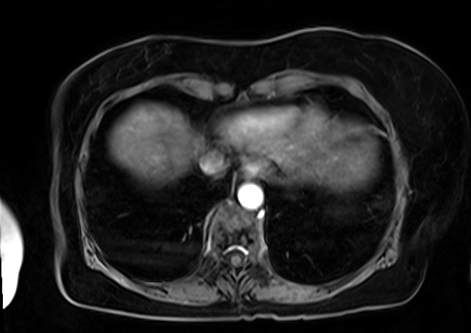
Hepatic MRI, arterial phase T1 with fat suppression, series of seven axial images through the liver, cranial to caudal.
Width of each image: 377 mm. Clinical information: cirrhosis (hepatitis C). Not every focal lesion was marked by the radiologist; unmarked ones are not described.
Image 1
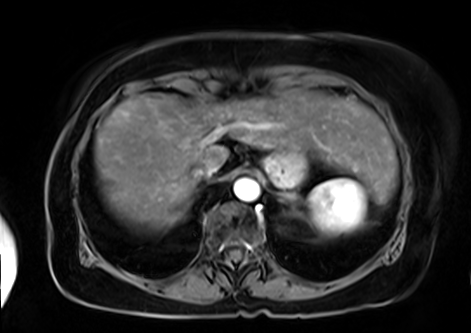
Image 2
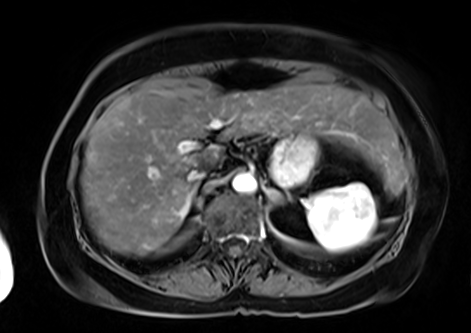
Image 3: A nodule of 16 mm in segment VIII enhances more than the liver in the arterial phase.
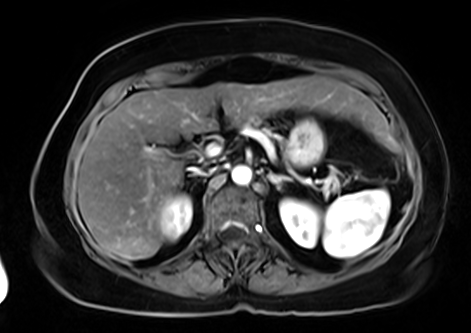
Image 4
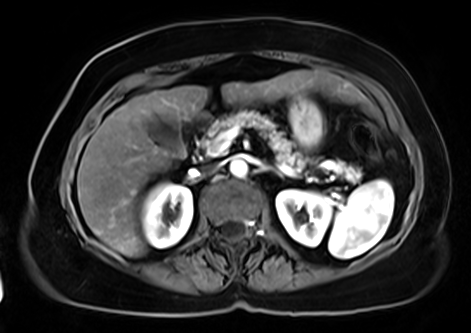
Image 5
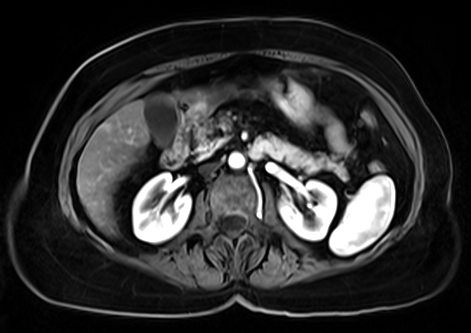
Image 6
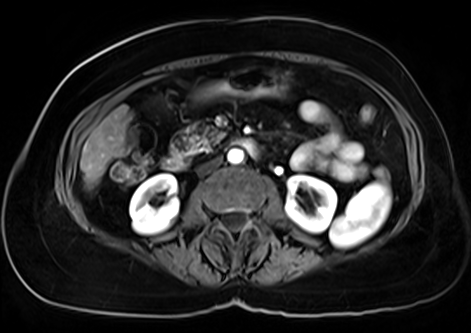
Image 7
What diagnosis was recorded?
One lesion marked on this exam: nodule of 16 mm in segment VIII, recorded as HCC. Recorded pattern: single tumor; Barcelona criteria: very early stage. The radiologist recorded mild cirrhotic distortion.